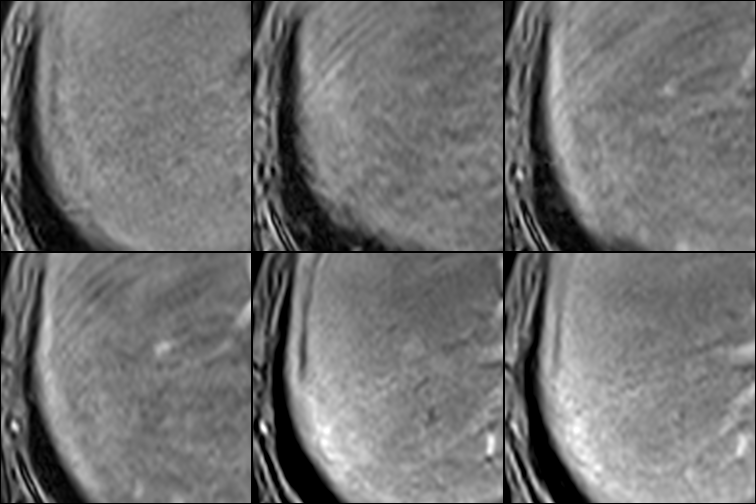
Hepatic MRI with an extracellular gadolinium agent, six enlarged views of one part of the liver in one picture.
Top row, left to right: pre-contrast T1; first of three arterial acquisitions; second of three arterial acquisitions. Bottom row: third of three arterial acquisitions; portal venous phase; delayed phase.
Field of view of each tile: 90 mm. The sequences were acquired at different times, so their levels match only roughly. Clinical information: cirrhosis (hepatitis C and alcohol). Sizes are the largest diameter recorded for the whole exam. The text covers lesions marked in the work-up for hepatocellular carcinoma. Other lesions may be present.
Findings: A 9 mm segment 8 nodule is seen. It shows arterial phase hyperenhancement. It has nearly the same signal as the liver in the portal venous phase and shows no capsule. It has no correlate on pre-contrast T1 or in the delayed phase. The radiologist also recorded washout in the portal venous phase, which is at most subtle on these views.
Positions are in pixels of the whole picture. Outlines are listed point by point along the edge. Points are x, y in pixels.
Outline of the nodule on the third arterial phase tile: (163, 340) (171, 344) (173, 352) (155, 358) (153, 350) (157, 342).
IMPRESSION: 9 mm segment 8 nodule. Major features: arterial phase hyperenhancement and washout. LI-RADS LR-4. The radiologist's working diagnosis was a dysplastic nodule.